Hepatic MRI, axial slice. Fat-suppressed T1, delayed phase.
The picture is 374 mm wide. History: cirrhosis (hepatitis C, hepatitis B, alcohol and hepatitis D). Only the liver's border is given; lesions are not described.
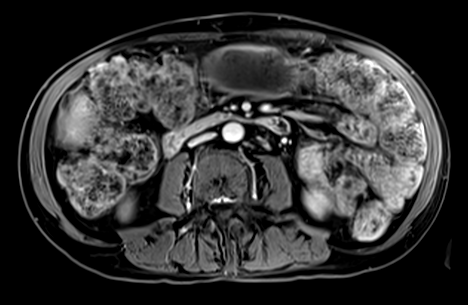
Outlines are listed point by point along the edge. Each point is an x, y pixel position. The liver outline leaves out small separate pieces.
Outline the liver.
Liver outline: 83,95 87,96 89,105 86,129 83,138 77,144 72,144 69,139 69,117 71,115 71,109.